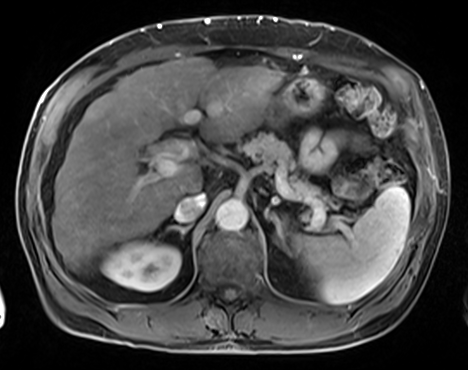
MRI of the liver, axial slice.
T1 fat-sat after contrast, arterial phase.
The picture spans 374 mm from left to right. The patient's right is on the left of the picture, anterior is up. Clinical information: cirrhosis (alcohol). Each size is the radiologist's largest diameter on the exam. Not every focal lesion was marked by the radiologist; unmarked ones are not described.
There is an observation of 16 mm in segment 3. It shows arterial phase hyperenhancement.
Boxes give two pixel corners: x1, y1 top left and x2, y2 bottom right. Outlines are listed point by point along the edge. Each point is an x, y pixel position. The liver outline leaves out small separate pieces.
The observation lies within x1=207 y1=102 x2=222 y2=117.
Liver outline: 189,59 204,59 215,68 216,72 227,67 236,69 258,69 271,74 282,74 286,79 270,91 259,122 229,140 209,141 205,139 200,131 200,126 205,116 204,110 198,103 191,106 182,104 178,114 178,120 174,124 165,128 156,138 144,145 138,151 135,157 135,187 143,188 151,186 158,182 169,180 189,169 194,168 200,172 200,185 194,190 181,194 173,209 151,230 101,249 86,267 72,265 66,259 63,250 58,244 56,234 56,201 57,185 68,160 77,128 96,103 113,93 127,79 145,70.